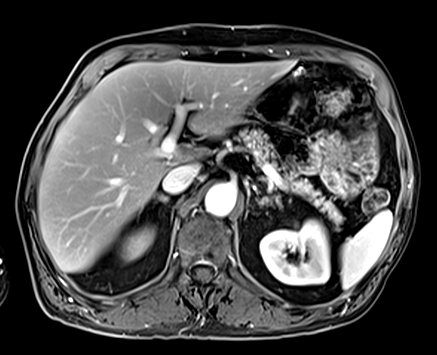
MRI abdomen, liver protocol, transverse image.
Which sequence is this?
T1 fat-sat after contrast, portal venous phase.
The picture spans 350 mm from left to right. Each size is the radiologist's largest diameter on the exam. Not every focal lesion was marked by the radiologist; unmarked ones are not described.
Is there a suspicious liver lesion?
No HCC was found on this exam. No cirrhosis was recorded.
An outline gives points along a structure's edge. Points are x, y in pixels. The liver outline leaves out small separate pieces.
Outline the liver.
Liver outline: (287, 62) (294, 62) (283, 73) (262, 86) (242, 112) (219, 132) (203, 132) (196, 129) (191, 123) (193, 114) (201, 107) (201, 103) (197, 99) (189, 96) (177, 99) (169, 111) (165, 127) (157, 143) (157, 151) (161, 155) (171, 155) (180, 146) (186, 145) (200, 151) (208, 151) (206, 156) (181, 160) (168, 166) (162, 172) (150, 196) (129, 216) (90, 264) (80, 269) (68, 269) (62, 265) (50, 248) (43, 229) (41, 205) (43, 202) (44, 175) (60, 132) (80, 106) (108, 78) (127, 68) (164, 65) (166, 63) (206, 66) (263, 66) (270, 63).